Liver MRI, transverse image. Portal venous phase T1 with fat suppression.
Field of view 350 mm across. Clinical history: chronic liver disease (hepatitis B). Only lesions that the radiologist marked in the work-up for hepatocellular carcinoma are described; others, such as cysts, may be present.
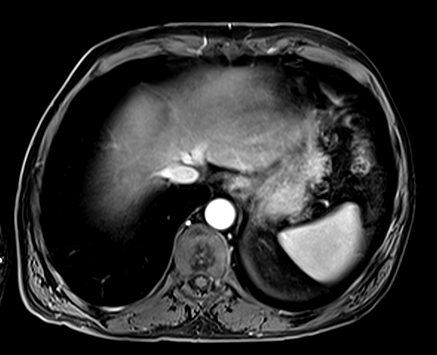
Conclusion: No hepatocellular carcinoma was diagnosed in this patient.
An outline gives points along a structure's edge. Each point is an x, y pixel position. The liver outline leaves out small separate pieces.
The outline of the liver runs through 210,71 239,72 260,84 288,115 288,117 291,118 295,125 295,135 288,147 273,160 260,168 232,168 221,163 212,162 195,151 186,151 162,163 153,170 153,176 161,181 161,184 145,193 120,215 108,215 99,206 96,200 96,170 115,126 129,108 135,97 145,90 156,87 168,87 191,75.